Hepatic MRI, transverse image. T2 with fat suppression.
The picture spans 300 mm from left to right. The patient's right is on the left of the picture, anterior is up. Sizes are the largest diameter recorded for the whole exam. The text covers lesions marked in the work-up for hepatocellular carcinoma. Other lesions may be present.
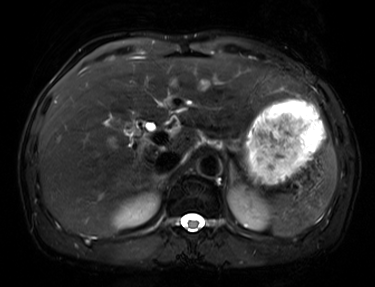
Description: This image shows an observation of 14 mm in segment 5. It has high signal on T2. A 12 mm observation in segment 2 is seen. It is hyperintense on T2. There is an observation of 18 mm in segment 2. It is hyperintense on T2. This slice passes off its center.
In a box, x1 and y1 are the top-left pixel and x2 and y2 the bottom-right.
Position of the observation in segment 5: x1=108 y1=135 x2=117 y2=146. Bounding box of the 12 mm observation in segment 2: x1=170 y1=77 x2=177 y2=86. Position of the 18 mm observation in segment 2: x1=197 y1=78 x2=210 y2=92.